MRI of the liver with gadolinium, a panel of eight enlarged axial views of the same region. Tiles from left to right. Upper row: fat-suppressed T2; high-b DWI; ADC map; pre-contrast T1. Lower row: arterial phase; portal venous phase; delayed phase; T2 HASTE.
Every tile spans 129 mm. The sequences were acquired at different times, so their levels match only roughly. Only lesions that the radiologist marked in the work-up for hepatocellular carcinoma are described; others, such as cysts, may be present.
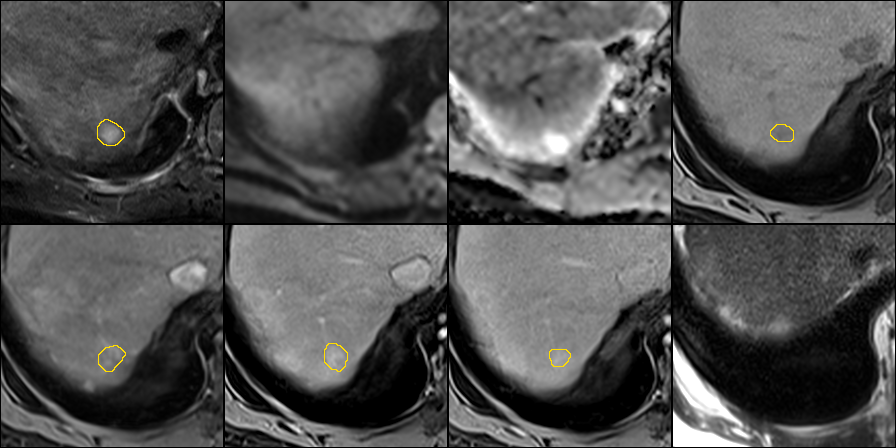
Description: A 15 mm segment 7 lesion is seen. It has high signal on T2. It is hypointense on pre-contrast T1. It is brighter than the liver in the arterial phase. It remains hyperintense to the liver in the portal venous phase without washout and has no enhancing capsule. It stays brighter than the liver in the delayed phase (no washout).
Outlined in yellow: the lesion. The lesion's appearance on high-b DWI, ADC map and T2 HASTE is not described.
Summary: 15 mm segment 7 lesion. LR-2, probably benign. Final label: hemangioma.